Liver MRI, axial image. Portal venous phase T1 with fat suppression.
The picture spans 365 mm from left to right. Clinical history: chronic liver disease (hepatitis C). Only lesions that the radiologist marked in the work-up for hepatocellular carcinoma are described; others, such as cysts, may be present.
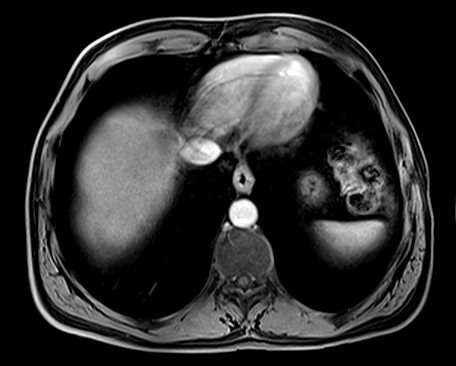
Conclusion: This patient had no HCC.
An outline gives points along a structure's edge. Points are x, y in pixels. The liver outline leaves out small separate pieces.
Liver outline: (124, 101) (148, 105) (160, 111) (169, 120) (182, 141) (182, 146) (177, 151) (177, 156) (184, 163) (184, 166) (181, 172) (178, 197) (169, 217) (153, 233) (151, 233) (139, 248) (126, 260) (110, 270) (100, 270) (96, 269) (87, 260) (75, 234) (74, 217) (72, 215) (71, 181) (78, 150) (91, 125) (98, 118).